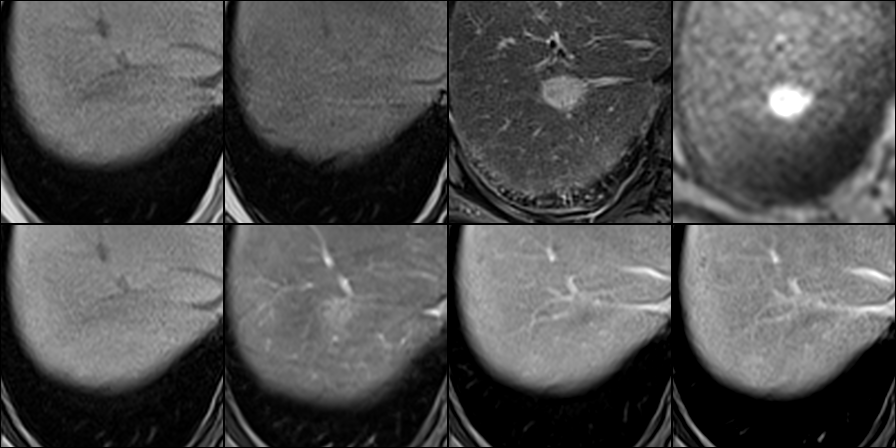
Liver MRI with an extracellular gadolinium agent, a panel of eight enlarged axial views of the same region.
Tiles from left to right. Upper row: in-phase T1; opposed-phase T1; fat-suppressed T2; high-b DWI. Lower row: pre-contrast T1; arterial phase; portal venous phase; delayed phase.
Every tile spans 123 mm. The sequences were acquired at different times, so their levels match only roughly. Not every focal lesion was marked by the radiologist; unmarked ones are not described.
This image shows a 30 mm segment VII lesion. It is brighter than the liver on T2. It is hypointense on pre-contrast T1. It enhances more than the liver in the arterial phase. It shows subtle washout in the portal venous phase. It has nearly the same signal as the liver in the delayed phase. The radiologist also recorded an enhancing capsule. These views pass off its widest part.
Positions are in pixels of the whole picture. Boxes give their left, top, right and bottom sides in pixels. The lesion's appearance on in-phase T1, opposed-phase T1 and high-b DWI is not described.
Position of the lesion on the pre-contrast T1 tile: left=97, top=303, right=132, bottom=327. Major LI-RADS features recorded: arterial phase hyperenhancement, washout and an enhancing capsule. LI-RADS LR-5. Biopsy showed poorly differentiated hepatocellular carcinoma.